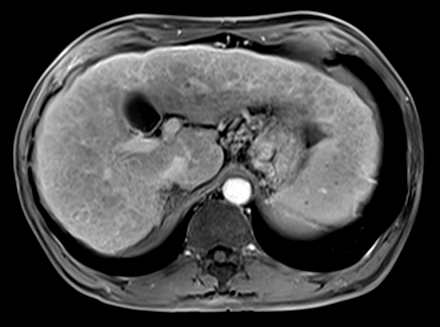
MRI of the liver, axial slice.
Fat-suppressed T1, delayed phase.
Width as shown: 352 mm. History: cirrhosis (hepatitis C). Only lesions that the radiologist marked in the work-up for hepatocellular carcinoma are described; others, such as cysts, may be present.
{"findings": "This image shows a 15 mm segment VII nodule. It is partly darker than the liver in the delayed phase (subtle washout) and has an enhancing capsule.", "impression": "On the whole exam it was read as LR-5, definitely HCC. Diagnosed as hepatocellular carcinoma on imaging."}